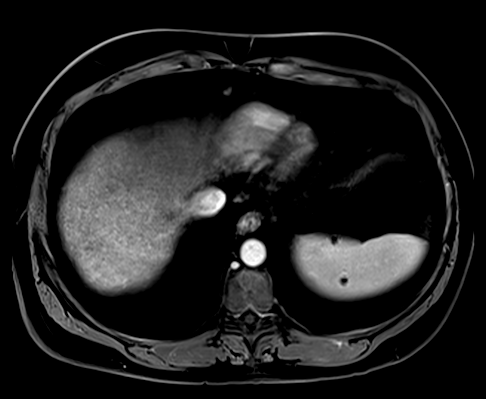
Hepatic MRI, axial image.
T1 fat-sat after contrast, delayed phase.
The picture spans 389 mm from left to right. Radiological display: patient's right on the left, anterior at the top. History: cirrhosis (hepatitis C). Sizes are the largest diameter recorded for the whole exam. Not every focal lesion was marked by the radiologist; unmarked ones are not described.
Description: There is a 14 mm lesion in segment VIII. It is darker than the liver in the delayed phase (washout) and has no enhancing capsule. This slice passes off its center.
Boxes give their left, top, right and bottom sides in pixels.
Position of the lesion: left=109, top=184, right=117, bottom=190.